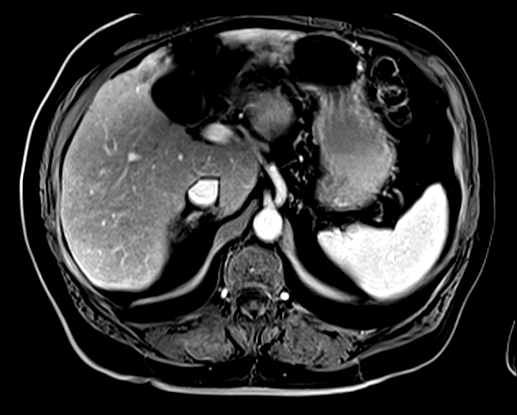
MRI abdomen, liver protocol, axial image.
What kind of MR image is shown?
Portal venous phase T1 with fat suppression.
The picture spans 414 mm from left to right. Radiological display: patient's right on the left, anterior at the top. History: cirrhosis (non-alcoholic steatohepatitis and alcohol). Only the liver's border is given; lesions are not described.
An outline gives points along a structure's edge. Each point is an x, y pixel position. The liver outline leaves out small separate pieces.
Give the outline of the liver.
The liver's border passes through (163, 48) (168, 51) (171, 56) (171, 61) (148, 86) (148, 96) (153, 105) (200, 144) (215, 146) (217, 148) (236, 149) (248, 154) (255, 163) (257, 174) (255, 176) (255, 181) (245, 194) (242, 204) (237, 209) (227, 214) (222, 214) (222, 195) (220, 192) (220, 181) (222, 177) (220, 175) (199, 176) (185, 190) (183, 195) (183, 207) (166, 226) (168, 258) (165, 266) (153, 281) (139, 289) (121, 288) (119, 286) (100, 286) (85, 272) (77, 261) (66, 235) (66, 224) (64, 222) (64, 168) (77, 133) (81, 129) (92, 105) (102, 94) (107, 84) (121, 75) (133, 74) (145, 59) (149, 56) (153, 56). A separate part of the liver in this plane: (265, 93) (269, 95) (275, 95) (278, 93) (283, 95) (291, 108) (291, 119) (288, 130) (278, 138) (266, 135) (253, 120) (253, 103) (260, 95). A separate part of the liver in this plane: (237, 31) (297, 31) (301, 33) (293, 38) (268, 43) (227, 43) (226, 39) (222, 35) (217, 35) (222, 33) (235, 33).